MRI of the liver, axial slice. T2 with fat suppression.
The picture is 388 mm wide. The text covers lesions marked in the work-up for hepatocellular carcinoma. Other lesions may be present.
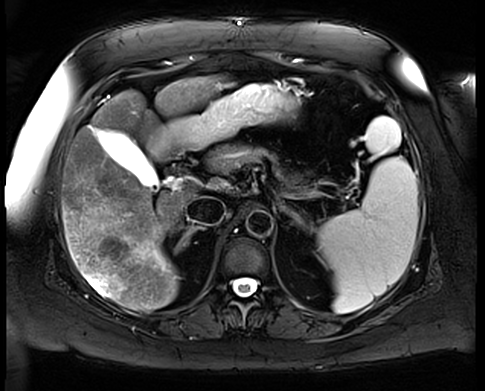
No hepatocellular carcinoma was diagnosed in this patient. The liver is cirrhotic.